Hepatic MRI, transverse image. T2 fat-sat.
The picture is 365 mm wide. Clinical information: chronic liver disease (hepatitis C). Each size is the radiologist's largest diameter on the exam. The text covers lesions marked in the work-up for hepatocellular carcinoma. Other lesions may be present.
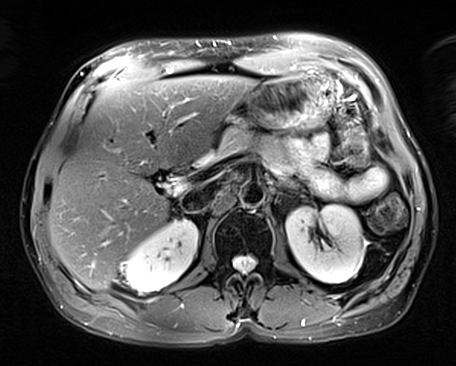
- Impression: This patient had no HCC.
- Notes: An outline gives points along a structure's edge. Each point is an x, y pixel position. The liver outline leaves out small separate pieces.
The outline of the liver runs through 192,77 241,78 243,80 253,80 254,82 239,96 238,100 236,100 235,103 226,110 214,130 211,143 202,152 189,156 174,164 157,167 151,173 127,173 138,180 145,182 153,189 155,194 166,200 166,214 160,223 149,230 121,256 113,270 110,283 107,286 93,286 85,281 74,270 74,268 67,263 59,250 53,235 53,208 55,206 56,187 62,170 79,147 88,117 102,101 116,92 130,87.